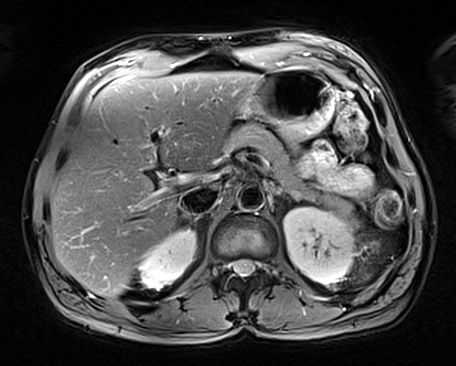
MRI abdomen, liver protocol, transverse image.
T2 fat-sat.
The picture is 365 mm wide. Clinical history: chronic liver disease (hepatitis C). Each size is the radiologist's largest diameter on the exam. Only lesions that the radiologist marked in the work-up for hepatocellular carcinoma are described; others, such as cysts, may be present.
This patient had no HCC.
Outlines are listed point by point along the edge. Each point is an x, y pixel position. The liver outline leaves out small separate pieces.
The outline of the liver runs through 201,72 244,72 256,75 256,77 237,93 230,109 224,137 210,161 198,167 184,167 182,169 172,167 161,156 161,146 169,136 169,127 166,124 159,124 147,133 147,140 153,146 153,159 150,165 141,170 146,175 150,188 139,197 126,201 122,208 128,214 142,215 152,211 160,203 174,202 175,222 168,234 151,246 134,263 130,276 119,289 104,292 81,283 67,272 58,257 53,243 52,211 62,179 70,167 79,136 93,104 99,95 116,81 141,80 143,78 170,80.